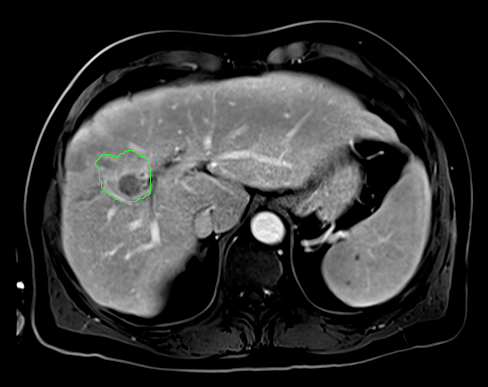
MRI of the liver, axial image.
Fat-suppressed T1, delayed phase.
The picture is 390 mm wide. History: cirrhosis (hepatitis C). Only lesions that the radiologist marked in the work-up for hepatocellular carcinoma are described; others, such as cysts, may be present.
There is a lesion of 70 mm in segment 8. It washes out in the delayed phase and is bordered by an enhancing capsule. It is cut away from its widest part here.
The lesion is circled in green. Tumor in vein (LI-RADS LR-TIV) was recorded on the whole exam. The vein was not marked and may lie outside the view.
Recorded as hepatocellular carcinoma.